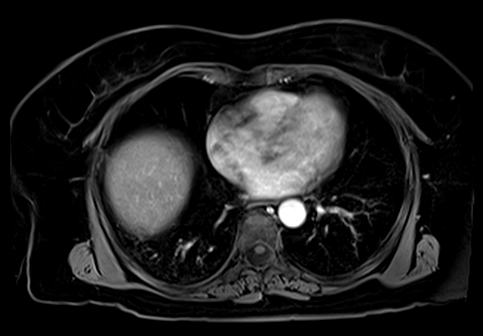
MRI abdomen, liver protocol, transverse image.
Portal venous phase T1 with fat suppression.
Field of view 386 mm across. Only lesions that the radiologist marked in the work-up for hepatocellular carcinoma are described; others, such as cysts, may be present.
This patient had no HCC. Chronic liver disease without cirrhosis.
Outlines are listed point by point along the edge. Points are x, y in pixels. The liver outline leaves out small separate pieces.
The outline of the liver runs through (148, 133) (159, 133) (161, 135) (174, 138) (186, 150) (190, 161) (189, 189) (184, 203) (177, 215) (166, 226) (155, 232) (137, 232) (135, 230) (128, 229) (121, 222) (115, 212) (111, 190) (109, 188) (108, 169) (114, 154) (126, 142).